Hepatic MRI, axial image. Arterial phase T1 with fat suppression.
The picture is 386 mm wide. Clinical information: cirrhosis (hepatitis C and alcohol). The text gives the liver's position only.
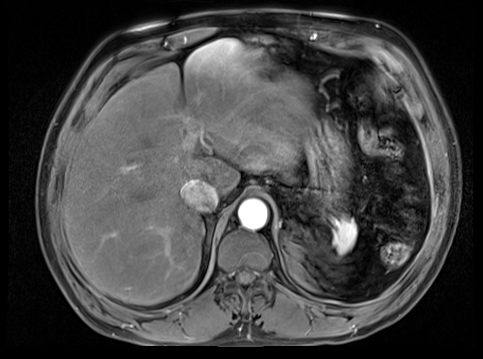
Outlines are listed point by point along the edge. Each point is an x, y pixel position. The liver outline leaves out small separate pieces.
The liver's border passes through 227,41 236,41 245,59 258,68 264,78 294,80 306,93 308,100 307,114 289,167 286,172 273,172 266,169 251,170 236,163 217,149 209,145 202,145 201,151 203,154 224,166 235,176 235,179 227,189 222,190 216,183 206,177 189,175 175,190 176,201 195,215 198,222 195,261 189,280 181,289 161,300 140,300 121,295 102,284 87,269 68,226 68,201 83,143 105,111 132,84 166,66 171,66 174,67 176,72 177,91 181,96 187,86 187,70 190,60 205,49.